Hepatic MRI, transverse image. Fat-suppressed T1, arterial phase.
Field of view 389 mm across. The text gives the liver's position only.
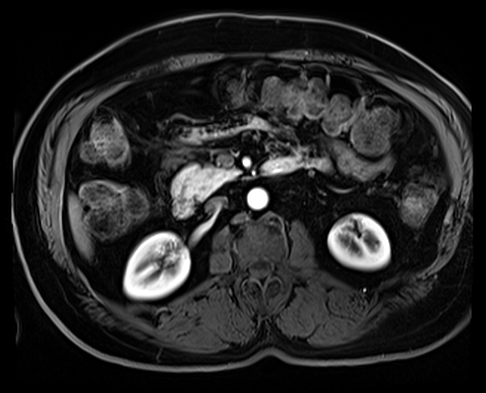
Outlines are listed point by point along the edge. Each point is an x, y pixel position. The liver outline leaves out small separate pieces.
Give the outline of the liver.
Liver outline: 72,199 77,202 79,207 83,231 89,243 89,254 85,253 81,248 74,230 74,223 71,215.